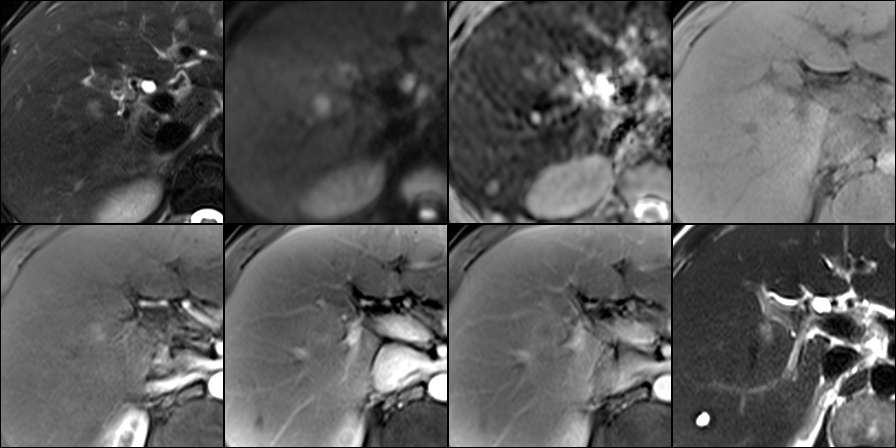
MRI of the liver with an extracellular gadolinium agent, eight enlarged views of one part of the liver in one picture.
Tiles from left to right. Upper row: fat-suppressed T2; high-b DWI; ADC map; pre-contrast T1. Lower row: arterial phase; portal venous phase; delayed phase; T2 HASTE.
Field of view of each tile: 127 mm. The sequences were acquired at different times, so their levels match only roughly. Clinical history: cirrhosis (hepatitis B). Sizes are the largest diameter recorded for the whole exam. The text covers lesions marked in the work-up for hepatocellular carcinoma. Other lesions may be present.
{"findings": "A nodule of 1.4 cm in segment V is seen. It is hyperintense on T2. It has high signal on high b-value diffusion. It is visible on the ADC map. It has nearly the same signal as the liver on pre-contrast T1. It shows arterial phase hyperenhancement. It shows subtle washout in the portal venous phase. It shows washout in the delayed phase. It is cut away from its widest part on these views.",
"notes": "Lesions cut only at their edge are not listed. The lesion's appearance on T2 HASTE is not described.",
"impression": "1.4 cm segment V nodule. Major LI-RADS features recorded: arterial phase hyperenhancement and washout. LR-5, definitely HCC. HCC by imaging criteria. Another marked finding is a 1.2 cm segment II nodule (LR-5, HCC by imaging)."}